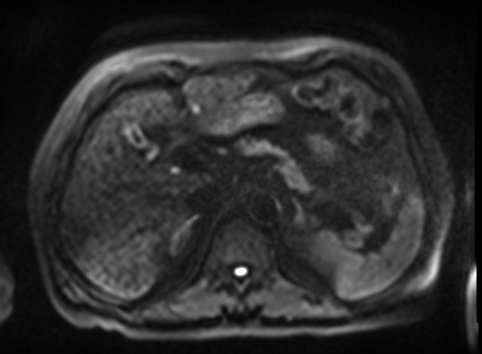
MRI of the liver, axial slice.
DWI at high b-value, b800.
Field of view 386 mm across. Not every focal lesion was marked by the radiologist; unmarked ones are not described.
This image shows a 10 mm segment III lesion. It is brighter than the liver on high b-value diffusion. With all sequences, the radiologist's category is LR-5, definitely HCC. Diagnosed as hepatocellular carcinoma on imaging.